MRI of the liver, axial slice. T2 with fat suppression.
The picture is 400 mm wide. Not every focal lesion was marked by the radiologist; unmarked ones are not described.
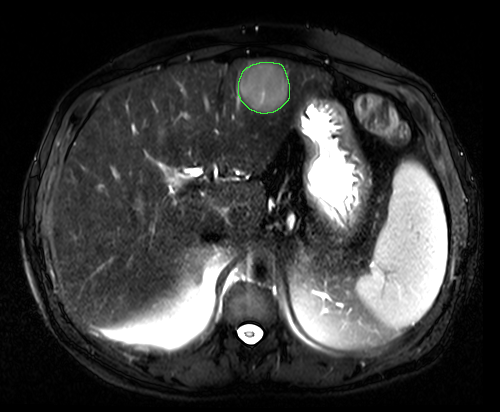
FINDINGS: There is a lesion of 42 mm in segment 3. It is hyperintense on T2.
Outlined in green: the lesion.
Summary: Reading of the full exam: LI-RADS category LR-5 (definitely HCC). Diagnosed as hepatocellular carcinoma on imaging.